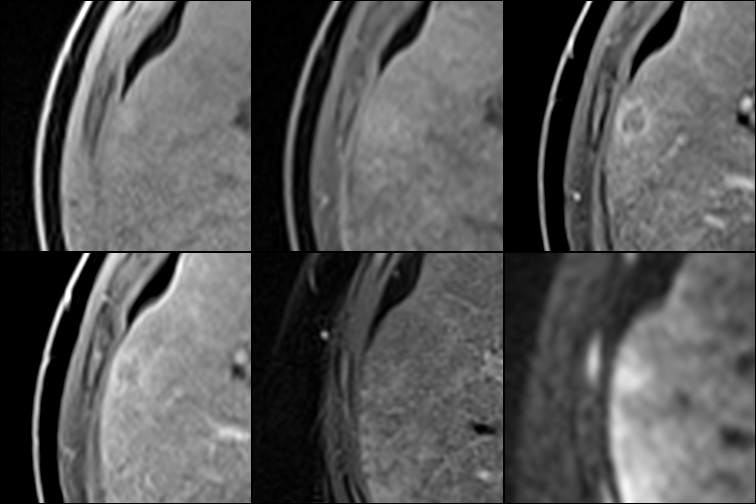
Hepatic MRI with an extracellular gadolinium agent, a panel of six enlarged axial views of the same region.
Tiles from left to right. Upper row: pre-contrast T1; arterial phase; portal venous phase. Lower row: delayed phase; fat-suppressed T2; high-b DWI.
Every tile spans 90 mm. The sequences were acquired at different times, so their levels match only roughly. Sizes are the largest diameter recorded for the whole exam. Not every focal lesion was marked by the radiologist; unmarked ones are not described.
- Findings: This image shows a 15 mm lesion in segment VIII. It is hyperintense on pre-contrast T1. It is brighter than the liver in the arterial phase. It shows subtle washout in the portal venous phase and has an enhancing capsule. It has nearly the same signal as the liver in the delayed phase. It is about isointense to the liver on T2. It is brighter than the liver on high b-value diffusion.
- Impression: 15 mm lesion in segment VIII. Further features on the exam: fat in the lesion. LR-5 (definitely HCC). HCC by imaging criteria. Another marked finding is a lesion of 28 mm in segment VIII (LR-5, HCC by imaging).